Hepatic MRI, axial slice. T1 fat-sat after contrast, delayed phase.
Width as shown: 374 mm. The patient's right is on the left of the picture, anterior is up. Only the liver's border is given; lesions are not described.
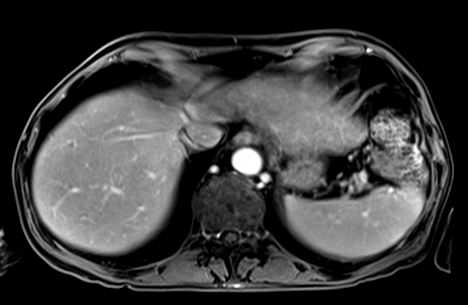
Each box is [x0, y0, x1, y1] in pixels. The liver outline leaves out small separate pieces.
Bounding box of the liver: [31, 69, 355, 252].